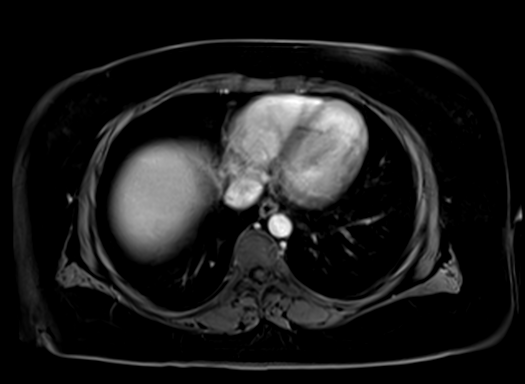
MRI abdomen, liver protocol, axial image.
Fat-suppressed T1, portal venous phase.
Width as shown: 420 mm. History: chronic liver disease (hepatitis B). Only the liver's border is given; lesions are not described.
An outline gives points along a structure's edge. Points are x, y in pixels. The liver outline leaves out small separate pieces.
The outline of the liver runs through 142,141 194,141 196,143 206,144 227,163 230,169 230,186 227,192 207,209 188,238 166,262 130,257 122,252 113,240 113,174 123,156 134,145.